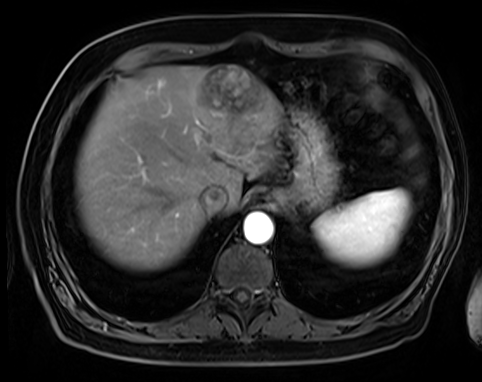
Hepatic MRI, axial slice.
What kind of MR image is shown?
Fat-suppressed T1, arterial phase.
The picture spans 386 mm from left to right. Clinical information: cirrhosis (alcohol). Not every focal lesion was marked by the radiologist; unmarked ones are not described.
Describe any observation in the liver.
A lesion of 62 mm in segments II and III is seen. It is darker than the liver in the arterial phase. Arterial phase hyperenhancement was recorded for this lesion but is not obvious on this image.
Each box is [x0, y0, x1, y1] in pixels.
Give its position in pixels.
Bounding box of the lesion: [199, 64, 265, 120].
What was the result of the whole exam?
On the whole exam it was read as LR-5, definitely HCC. Diagnosed as hepatocellular carcinoma on imaging.